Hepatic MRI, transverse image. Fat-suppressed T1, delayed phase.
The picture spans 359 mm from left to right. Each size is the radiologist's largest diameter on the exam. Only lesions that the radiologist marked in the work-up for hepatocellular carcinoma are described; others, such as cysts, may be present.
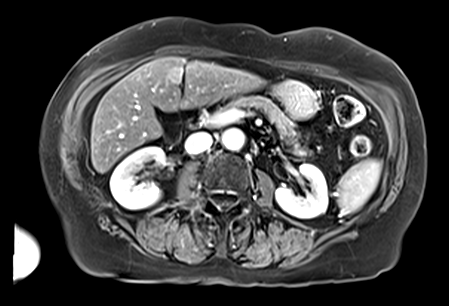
There is a 14 mm segment IV lesion. It is brighter than the liver in the delayed phase and has an enhancing capsule. The radiologist also recorded washout in the delayed phase, which is hard to see on this image.
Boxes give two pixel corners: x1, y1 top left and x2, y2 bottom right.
Position of the lesion: x1=169 y1=66 x2=183 y2=83.